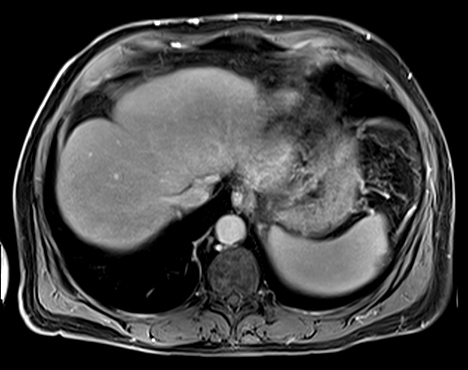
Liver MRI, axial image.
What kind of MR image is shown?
T1 fat-sat after contrast, portal venous phase.
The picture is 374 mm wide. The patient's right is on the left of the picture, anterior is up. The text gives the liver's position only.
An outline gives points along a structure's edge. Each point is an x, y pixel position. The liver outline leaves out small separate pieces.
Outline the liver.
Liver outline: (190, 69) (212, 69) (214, 71) (234, 75) (239, 78) (258, 94) (261, 103) (260, 115) (248, 138) (243, 144) (236, 160) (228, 169) (216, 174) (196, 178) (187, 187) (167, 196) (165, 198) (165, 202) (175, 213) (149, 237) (130, 248) (108, 248) (77, 230) (66, 218) (59, 193) (60, 165) (62, 163) (63, 156) (72, 138) (85, 126) (95, 121) (115, 125) (119, 124) (120, 119) (115, 110) (123, 100) (134, 92) (154, 81) (170, 77) (178, 72) (188, 71).